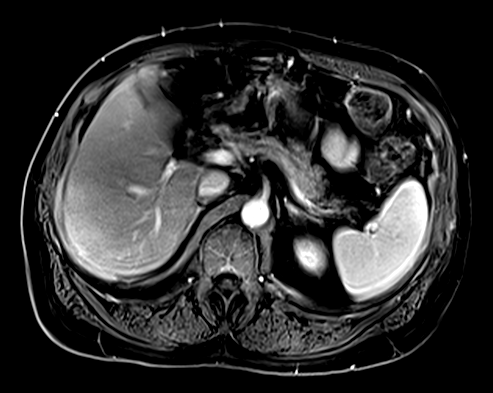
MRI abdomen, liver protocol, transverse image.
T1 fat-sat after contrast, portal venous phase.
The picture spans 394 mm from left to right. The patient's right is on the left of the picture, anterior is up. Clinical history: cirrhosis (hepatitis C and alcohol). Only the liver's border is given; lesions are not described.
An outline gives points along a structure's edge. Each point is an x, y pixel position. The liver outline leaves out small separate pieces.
Liver outline: 154,64 157,65 160,71 156,82 157,88 165,101 171,105 179,115 168,135 171,154 177,160 201,170 201,174 193,191 193,201 198,207 198,213 192,225 169,259 143,273 120,273 104,267 94,260 94,258 80,248 71,237 64,224 66,199 68,197 69,182 71,180 75,162 85,141 86,135 91,129 102,105 108,96 122,82 139,71.